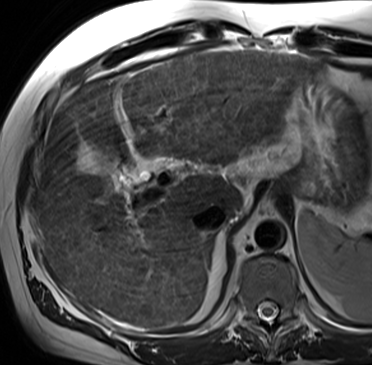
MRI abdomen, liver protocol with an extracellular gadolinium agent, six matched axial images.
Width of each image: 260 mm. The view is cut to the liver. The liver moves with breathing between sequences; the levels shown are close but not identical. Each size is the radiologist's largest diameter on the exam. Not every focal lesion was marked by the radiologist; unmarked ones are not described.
(1/6) T2, fat suppression incomplete.
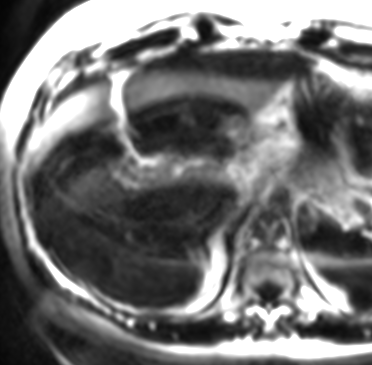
(2/6) Diffusion-weighted, high b-value (b = 600). The 29 mm segment 7 observation cannot be told from the liver on high b-value diffusion.
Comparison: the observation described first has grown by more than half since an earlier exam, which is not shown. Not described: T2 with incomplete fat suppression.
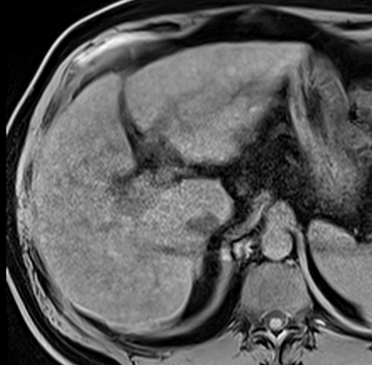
(3/6) Pre-contrast T1 with fat suppression. The observation has no correlate on pre-contrast T1.
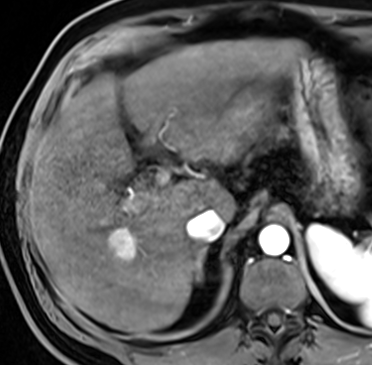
(4/6) Arterial phase T1 with fat suppression. The observation enhances more than the liver in the arterial phase.
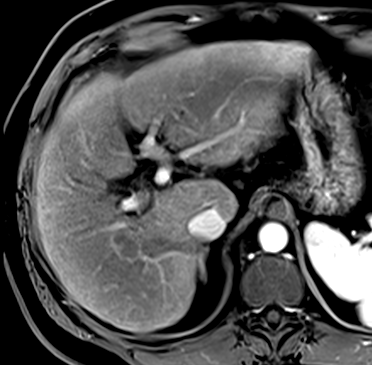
(5/6) Fat-suppressed T1, portal venous phase. The observation washes out in the portal venous phase and has an enhancing capsule.
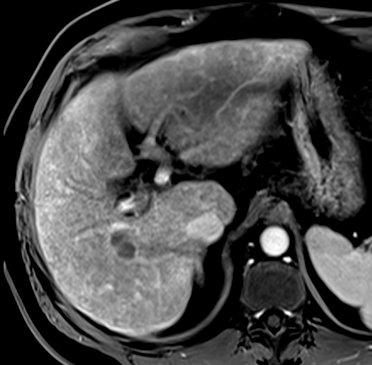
(6/6) Delayed phase T1 with fat suppression. The observation is darker than the liver in the delayed phase (washout) and has an enhancing capsule.
LI-RADS category LR-5 (definitely HCC). Diagnosed as hepatocellular carcinoma on imaging.